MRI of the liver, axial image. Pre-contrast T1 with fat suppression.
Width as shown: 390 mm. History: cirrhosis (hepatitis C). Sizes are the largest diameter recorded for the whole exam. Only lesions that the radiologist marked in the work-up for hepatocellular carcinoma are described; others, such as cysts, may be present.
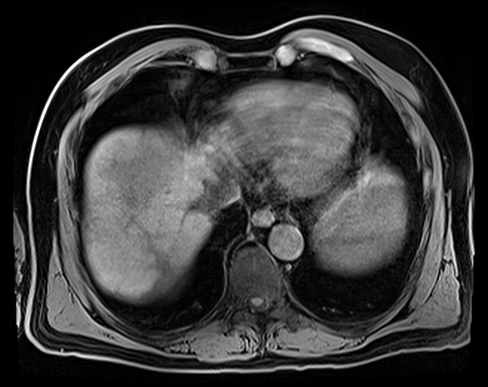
{"findings": "This image shows a lesion of 7.0 cm in segment 8. It is hypointense on pre-contrast T1.",
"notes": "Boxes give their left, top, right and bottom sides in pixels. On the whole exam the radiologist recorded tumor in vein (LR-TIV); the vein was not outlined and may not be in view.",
"position": "Bounding box of the lesion: left=95, top=136, right=167, bottom=208."}